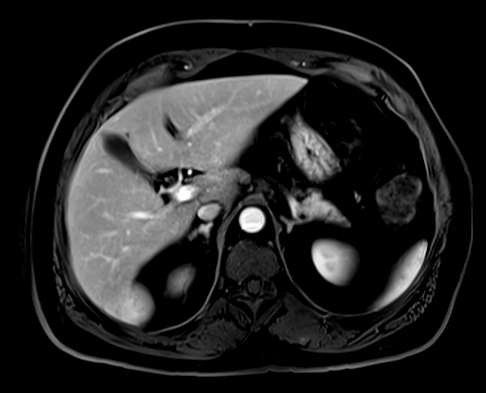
Hepatic MRI, transverse image.
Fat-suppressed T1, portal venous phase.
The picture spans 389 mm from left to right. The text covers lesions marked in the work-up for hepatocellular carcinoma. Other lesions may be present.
Description: Observation of 50 mm in segments VI and VII. It does not wash out in the portal venous phase. It is cut away from its widest part here. An enhancing capsule in the portal venous phase was recorded for this lesion.
Summary: On the whole exam it was read as LR-5, definitely HCC. Diagnosed as hepatocellular carcinoma on imaging.